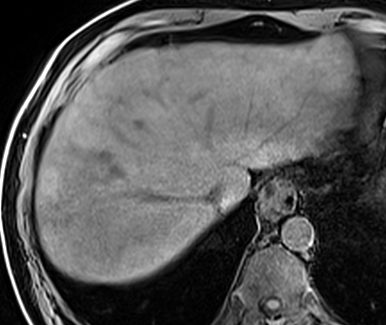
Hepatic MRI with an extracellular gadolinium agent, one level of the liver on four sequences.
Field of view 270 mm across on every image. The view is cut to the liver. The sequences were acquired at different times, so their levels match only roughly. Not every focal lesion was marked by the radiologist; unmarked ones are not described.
Image 1: Pre-contrast T1 with fat suppression.
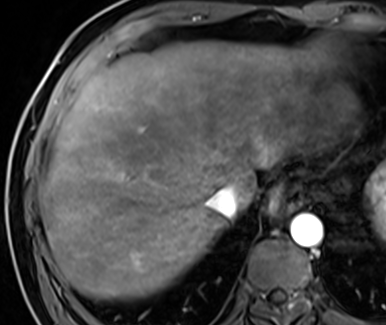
Image 2: Arterial phase T1 with fat suppression.
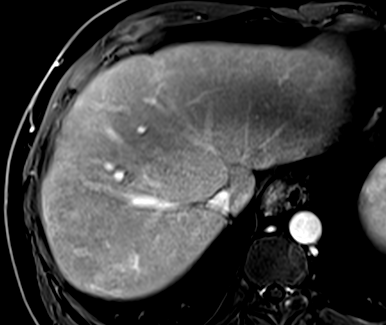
Image 3: T1 fat-sat after contrast, portal venous phase.
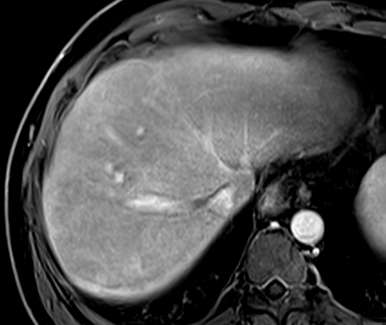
Image 4: T1 fat-sat after contrast, delayed phase.
No HCC was found on this exam. The liver is cirrhotic.